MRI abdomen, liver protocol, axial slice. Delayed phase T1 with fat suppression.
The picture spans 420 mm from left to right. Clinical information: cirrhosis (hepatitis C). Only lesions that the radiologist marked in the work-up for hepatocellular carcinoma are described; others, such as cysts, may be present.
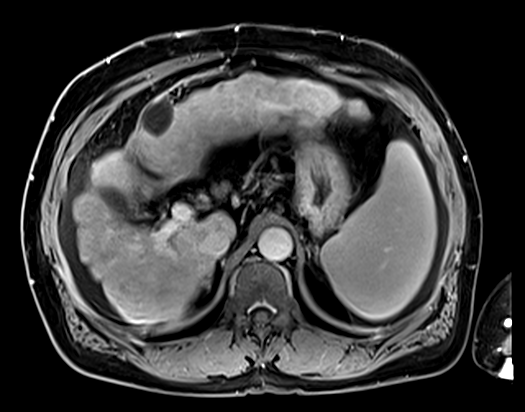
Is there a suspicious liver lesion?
No hepatocellular carcinoma was diagnosed in this patient.